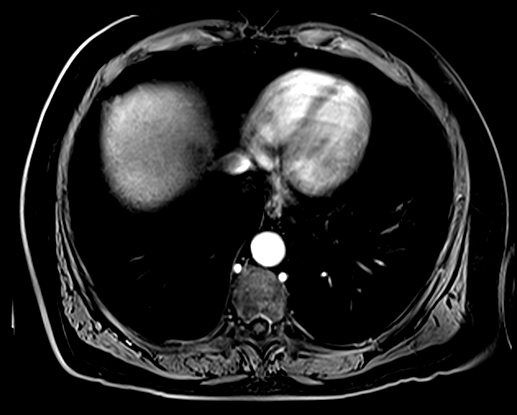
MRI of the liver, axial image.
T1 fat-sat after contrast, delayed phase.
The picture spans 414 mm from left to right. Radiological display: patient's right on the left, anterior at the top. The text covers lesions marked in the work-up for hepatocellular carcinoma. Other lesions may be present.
- Findings: 19 mm lesion in segment 8. It is about isointense to the liver in the delayed phase and has no enhancing capsule. The radiologist also recorded washout in the delayed phase, which is at most subtle on this image.
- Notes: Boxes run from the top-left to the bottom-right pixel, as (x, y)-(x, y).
- Position: The lesion lies within (128, 161)-(143, 179).